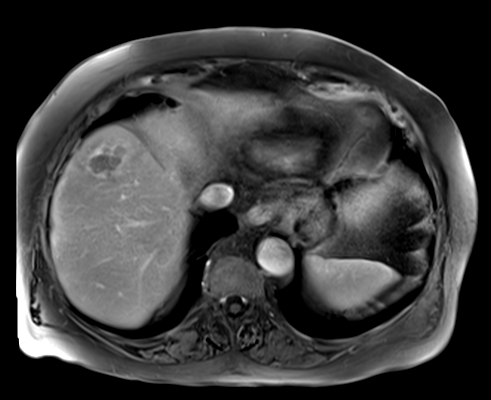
MRI of the liver, transverse image.
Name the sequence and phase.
Fat-suppressed T1, delayed phase.
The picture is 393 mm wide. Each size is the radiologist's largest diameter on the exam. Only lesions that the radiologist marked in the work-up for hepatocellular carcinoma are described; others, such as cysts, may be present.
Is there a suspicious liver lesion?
57 mm mass in segment 8. It is darker than the liver in the delayed phase (washout) and is bordered by an enhancing capsule. It is cut away from its widest part here.
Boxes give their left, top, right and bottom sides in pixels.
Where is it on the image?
Bounding box of the mass: left=87, top=138, right=132, bottom=177.
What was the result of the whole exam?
Reading of the full exam: LI-RADS category LR-5 (definitely HCC). Diagnosed as hepatocellular carcinoma on imaging.